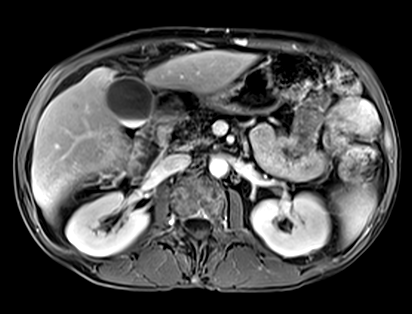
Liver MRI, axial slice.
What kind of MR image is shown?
Fat-suppressed T1, delayed phase.
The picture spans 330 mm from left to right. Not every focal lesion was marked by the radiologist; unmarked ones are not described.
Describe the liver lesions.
A 15 mm observation in segment V is seen. It shows no washout in the delayed phase.
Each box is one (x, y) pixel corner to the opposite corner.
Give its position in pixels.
Position of the observation: (101, 130) to (111, 146).
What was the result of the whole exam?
With all sequences, the radiologist's category is LR-4, probably HCC. Tissue diagnosis: moderately differentiated HCC.